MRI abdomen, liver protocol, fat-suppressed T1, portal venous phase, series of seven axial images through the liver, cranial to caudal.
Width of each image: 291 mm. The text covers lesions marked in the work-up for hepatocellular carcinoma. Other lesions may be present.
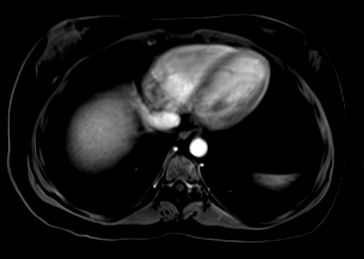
1.
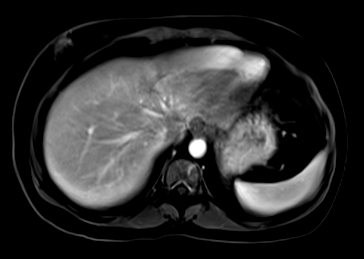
2.
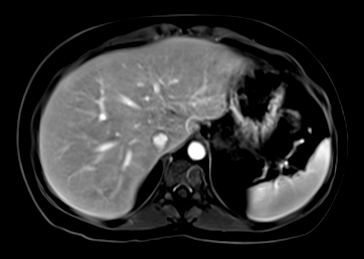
3.
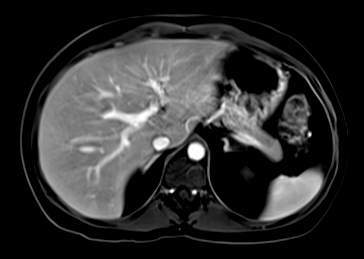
4.
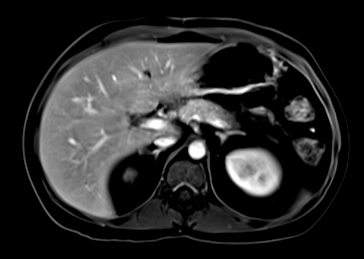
5.
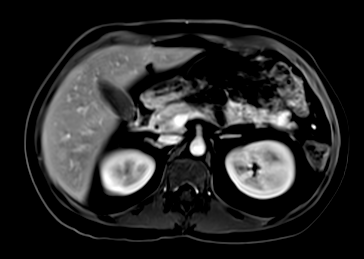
6.
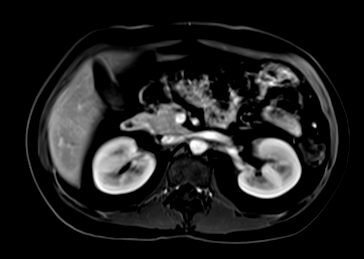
7.
No hepatocellular carcinoma was diagnosed in this patient. No cirrhosis was recorded.